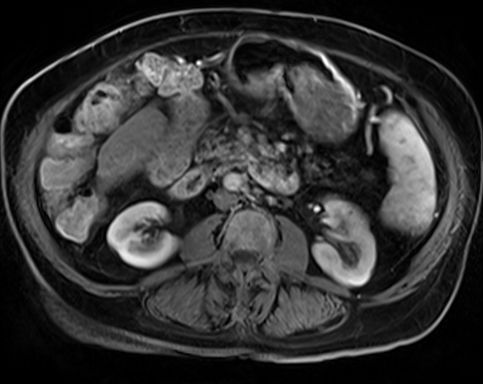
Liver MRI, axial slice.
T1 fat-sat after contrast, arterial phase.
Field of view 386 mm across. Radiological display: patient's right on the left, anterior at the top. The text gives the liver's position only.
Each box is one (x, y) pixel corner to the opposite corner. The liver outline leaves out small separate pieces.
The liver lies within (100, 107) to (160, 183).